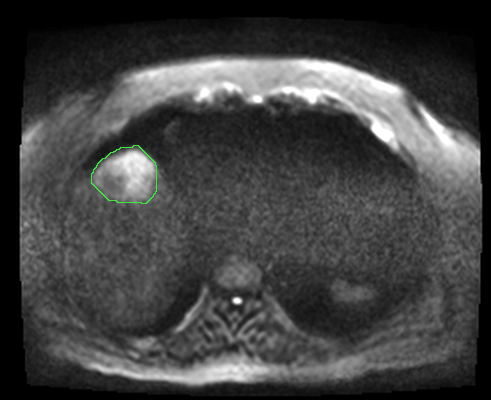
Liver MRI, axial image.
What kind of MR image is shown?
Diffusion-weighted, high b-value (b = 800).
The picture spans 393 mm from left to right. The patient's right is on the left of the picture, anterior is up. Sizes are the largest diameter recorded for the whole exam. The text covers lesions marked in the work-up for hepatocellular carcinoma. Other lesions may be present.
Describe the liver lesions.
57 mm lesion in segment 8. It has high signal on high b-value diffusion.
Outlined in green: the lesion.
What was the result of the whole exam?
With all sequences, the radiologist's category is LI-RADS category LR-5 (definitely HCC). Diagnosed as hepatocellular carcinoma on imaging.